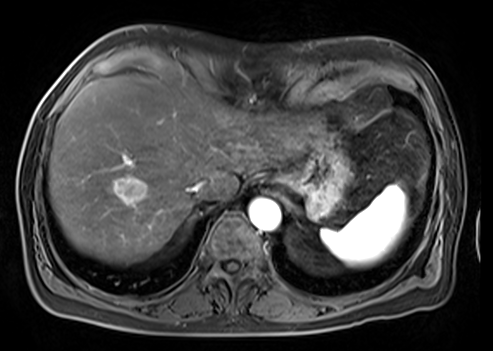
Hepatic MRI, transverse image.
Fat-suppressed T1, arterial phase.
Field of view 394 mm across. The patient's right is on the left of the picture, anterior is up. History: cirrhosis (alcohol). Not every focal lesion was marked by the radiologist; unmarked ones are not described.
Findings: This image shows a 30 mm segment VII observation. It is hyperenhancing in the arterial phase.
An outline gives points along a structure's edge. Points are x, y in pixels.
The outline of the observation runs through 118,181 144,182 147,183 148,190 140,198 131,202 125,202 116,191 116,184.
Summary: On the whole exam it was read as LI-RADS LR-5. Tissue diagnosis: poorly differentiated HCC.